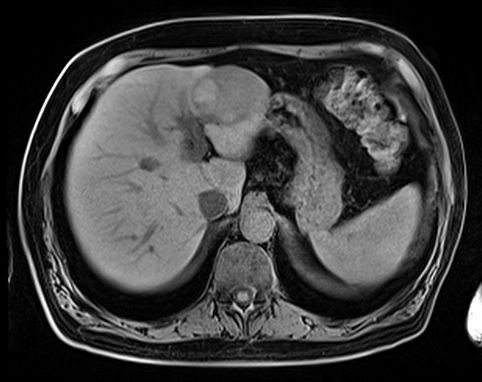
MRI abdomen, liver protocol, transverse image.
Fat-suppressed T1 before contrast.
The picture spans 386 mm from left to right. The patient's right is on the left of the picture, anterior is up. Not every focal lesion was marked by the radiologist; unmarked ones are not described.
There is an observation of 62 mm in segments 2 and 3. It has low signal on pre-contrast T1.
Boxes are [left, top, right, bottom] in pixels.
Position of the observation: [195, 64, 268, 120].